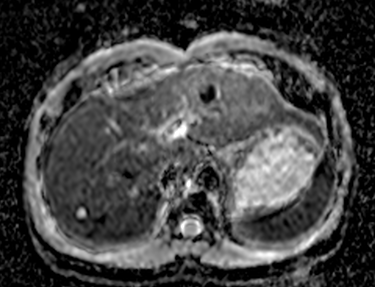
Liver MRI, axial slice.
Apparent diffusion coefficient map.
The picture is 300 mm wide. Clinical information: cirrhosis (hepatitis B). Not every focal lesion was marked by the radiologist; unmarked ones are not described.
This image shows an 18 mm segment 2 lesion. It is visible on the ADC map.
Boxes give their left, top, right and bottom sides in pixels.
Position of the lesion: left=200, top=83, right=219, bottom=102.